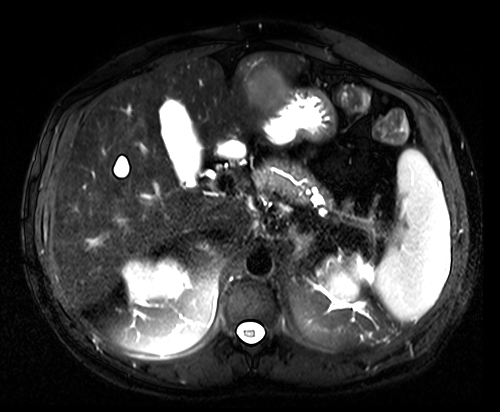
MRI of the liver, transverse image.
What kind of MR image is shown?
Fat-suppressed T2.
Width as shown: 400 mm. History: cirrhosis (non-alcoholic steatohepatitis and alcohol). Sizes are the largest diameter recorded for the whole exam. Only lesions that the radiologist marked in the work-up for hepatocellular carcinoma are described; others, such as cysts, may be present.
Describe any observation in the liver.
This image shows a 42 mm segment III lesion. It is brighter than the liver on T2.
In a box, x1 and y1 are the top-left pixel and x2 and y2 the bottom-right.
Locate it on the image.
Bounding box of the lesion: x1=247 y1=69 x2=285 y2=105.
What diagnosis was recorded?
With all sequences, the radiologist's category is LI-RADS category LR-5 (definitely HCC). Diagnosed as hepatocellular carcinoma on imaging.